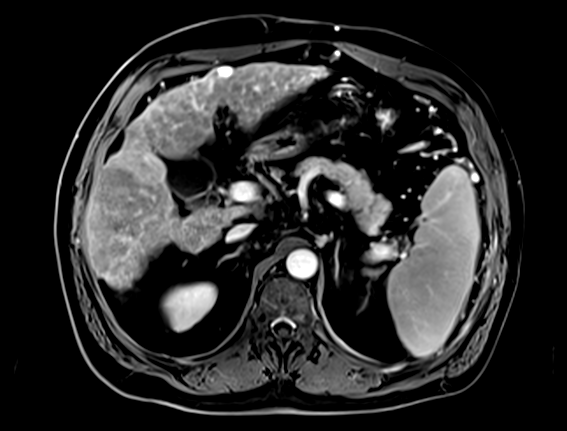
Liver MRI, transverse image.
Fat-suppressed T1, delayed phase.
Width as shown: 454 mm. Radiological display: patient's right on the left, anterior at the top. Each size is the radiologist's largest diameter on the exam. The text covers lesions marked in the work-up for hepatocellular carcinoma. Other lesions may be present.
{"findings": "An observation of 48 mm in segment V is seen. It is brighter than the liver in the delayed phase and is bordered by an enhancing capsule. The radiologist also recorded washout in the delayed phase, which is hard to see on this image.",
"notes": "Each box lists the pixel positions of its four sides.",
"position": "Bounding box of the observation: left=119, top=150, right=164, bottom=181."}